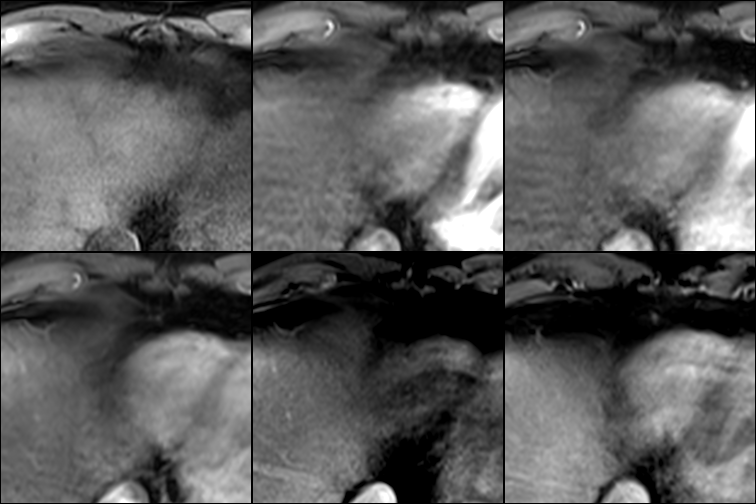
MRI abdomen, liver protocol with gadolinium, six enlarged views of one part of the liver in one picture.
Top row, left to right: pre-contrast T1; first of three arterial acquisitions; second of three arterial acquisitions. Bottom row: arterial phase, third of three in one breath-hold; portal venous phase; delayed phase.
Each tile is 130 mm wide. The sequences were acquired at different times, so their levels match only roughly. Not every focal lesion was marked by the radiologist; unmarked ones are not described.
Conclusion: No HCC was found on this exam. Known cirrhosis.